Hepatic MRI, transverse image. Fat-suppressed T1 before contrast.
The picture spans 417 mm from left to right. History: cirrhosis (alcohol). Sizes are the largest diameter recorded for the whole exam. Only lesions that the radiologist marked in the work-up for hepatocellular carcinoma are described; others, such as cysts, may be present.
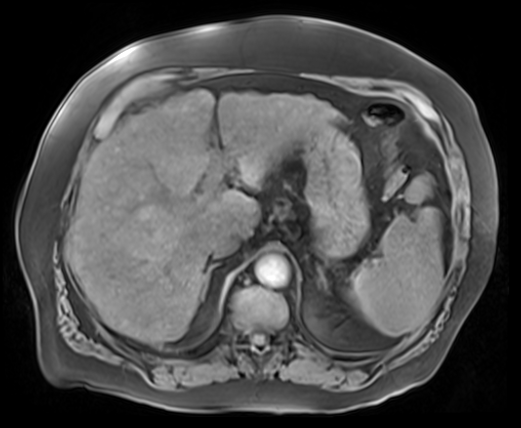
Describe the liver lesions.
Segment 5 nodule. It is brighter than the liver on pre-contrast T1.
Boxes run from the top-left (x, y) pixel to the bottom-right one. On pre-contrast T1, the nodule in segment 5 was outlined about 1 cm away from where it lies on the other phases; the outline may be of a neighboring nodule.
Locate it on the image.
Position of the nodule: (140, 208) to (149, 219).